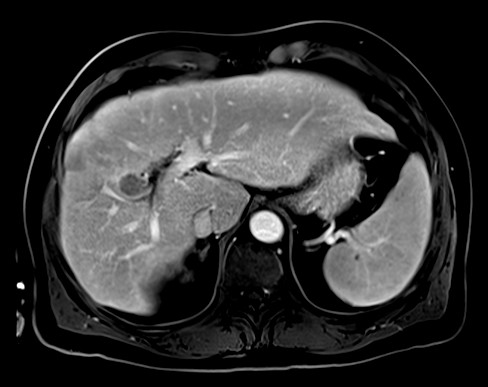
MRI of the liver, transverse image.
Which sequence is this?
Delayed phase T1 with fat suppression.
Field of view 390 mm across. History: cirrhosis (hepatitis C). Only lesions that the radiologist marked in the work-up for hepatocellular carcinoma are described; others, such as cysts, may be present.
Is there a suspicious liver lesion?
A 70 mm mass in segment VIII is seen. It washes out in the delayed phase. This slice passes off its center. An enhancing capsule in the delayed phase was recorded for this lesion.
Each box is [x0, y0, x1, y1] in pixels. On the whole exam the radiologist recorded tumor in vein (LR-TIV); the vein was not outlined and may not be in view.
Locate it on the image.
Bounding box of the mass: [102, 159, 149, 198].
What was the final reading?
Recorded diagnosis: HCC.